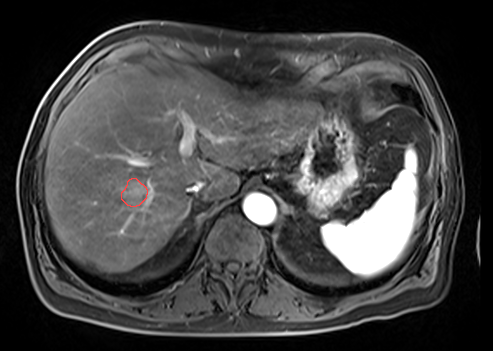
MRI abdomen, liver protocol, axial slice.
T1 fat-sat after contrast, arterial phase.
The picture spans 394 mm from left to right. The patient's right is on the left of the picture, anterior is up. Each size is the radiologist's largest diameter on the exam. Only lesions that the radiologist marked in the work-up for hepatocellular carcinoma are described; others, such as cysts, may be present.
A mass of 30 mm in segment VII is seen. It shows arterial phase hyperenhancement. It is cut away from its widest part here.
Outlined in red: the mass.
On the whole exam it was read as LR-5 (definitely HCC). Biopsy showed poorly differentiated hepatocellular carcinoma.